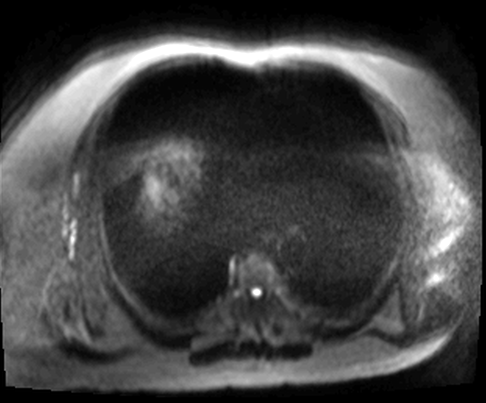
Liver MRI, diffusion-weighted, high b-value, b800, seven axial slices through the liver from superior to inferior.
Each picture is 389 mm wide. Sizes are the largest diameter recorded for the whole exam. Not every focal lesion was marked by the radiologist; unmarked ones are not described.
1.
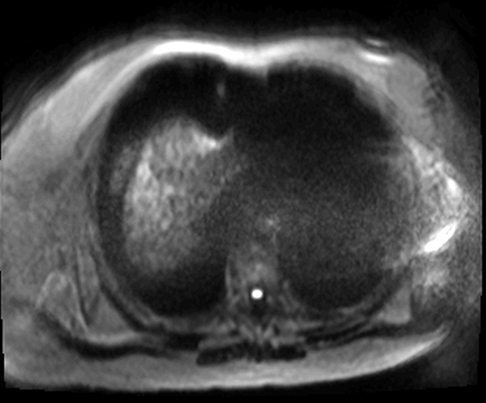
2.
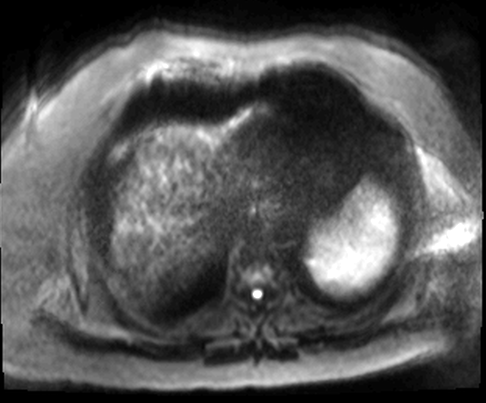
3.
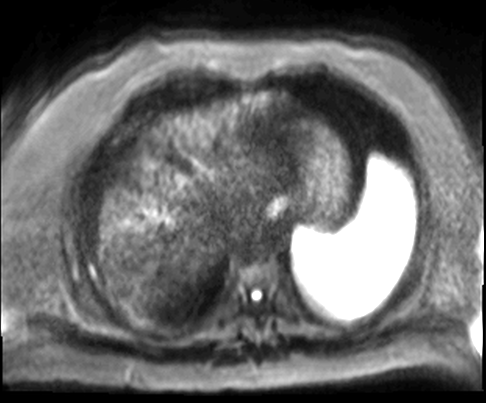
4.
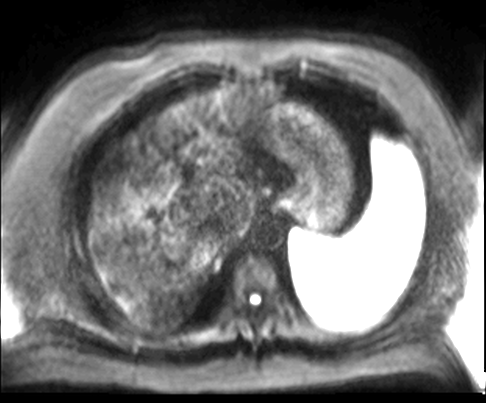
5.
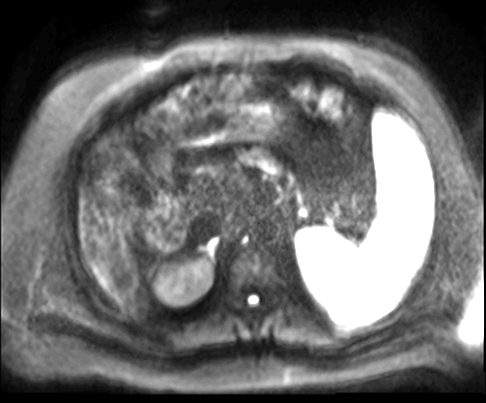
6.
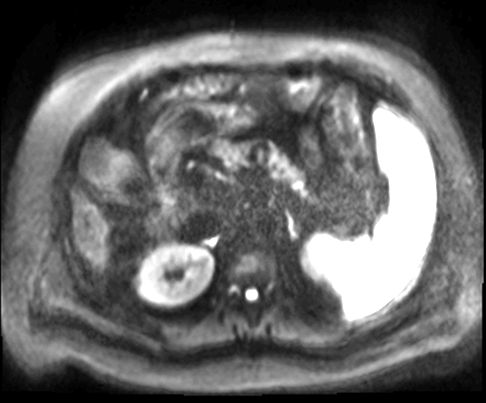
7.
Summary: No HCC was found on this exam. The liver is cirrhotic.